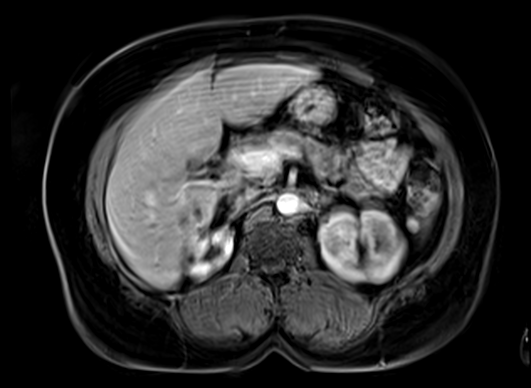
MRI of the liver, transverse image.
T1 fat-sat after contrast, portal venous phase.
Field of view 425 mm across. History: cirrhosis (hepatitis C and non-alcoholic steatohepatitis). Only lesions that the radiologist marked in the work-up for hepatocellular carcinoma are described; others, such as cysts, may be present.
- Findings: This image shows a 3.0 cm mass in segment 7. It is darker than the liver in the portal venous phase (washout) and shows no capsule.
- Impression: With all sequences, the radiologist's category is LI-RADS category LR-5 (definitely HCC). Biopsy: well differentiated hepatocellular carcinoma.